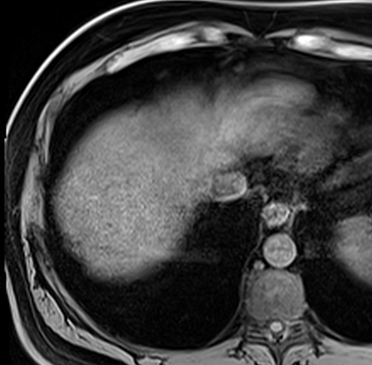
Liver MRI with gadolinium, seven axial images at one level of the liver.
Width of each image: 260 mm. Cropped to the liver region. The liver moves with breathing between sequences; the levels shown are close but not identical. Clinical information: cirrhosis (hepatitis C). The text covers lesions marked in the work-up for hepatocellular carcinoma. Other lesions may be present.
Image 1: Fat-suppressed T1 before contrast. The 14 mm nodule in segment 8 is not visible on pre-contrast T1.
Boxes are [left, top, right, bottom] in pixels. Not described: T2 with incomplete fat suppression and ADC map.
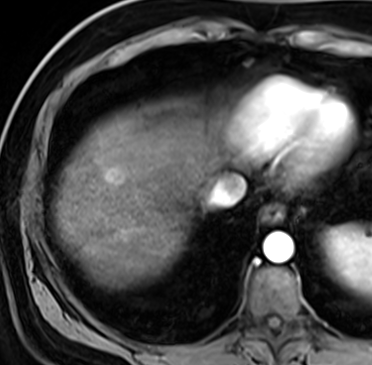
Image 2: T1 fat-sat after contrast, arterial phase. The nodule is hyperenhancing in the arterial phase. Bounding box of the nodule: [105, 169, 124, 182].
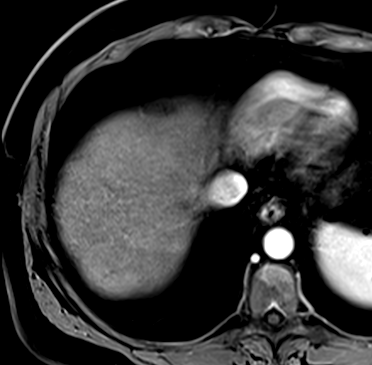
Image 3: Fat-suppressed T1, portal venous phase. The nodule has no correlate in the portal venous phase.
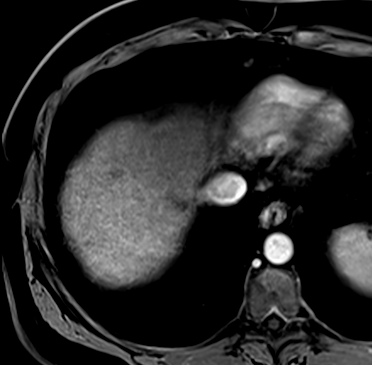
Image 4: T1 fat-sat after contrast, delayed phase. The nodule washes out in the delayed phase. The nodule lies within [112, 169, 124, 177].
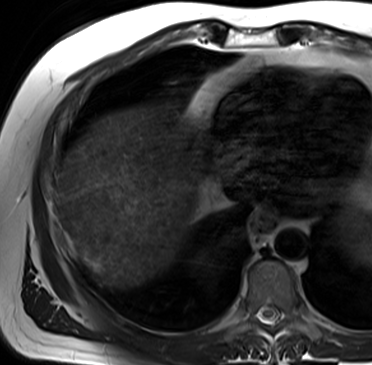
Image 5: T2 with incomplete fat suppression.
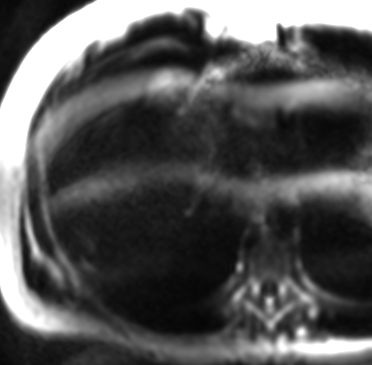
Image 6: Diffusion-weighted, high b-value (b = 600). The nodule is not visible on high b-value diffusion.
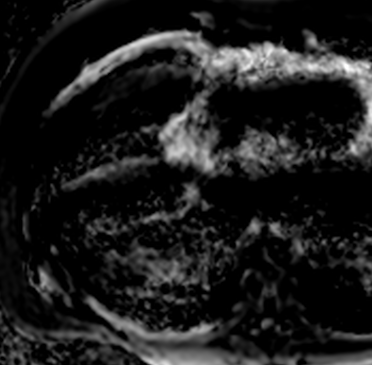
Image 7: Apparent diffusion coefficient map.
LR-4, probably HCC. The major features alone would give LR-5; the radiologist chose one step lower. The radiologist's working diagnosis was a dysplastic nodule.